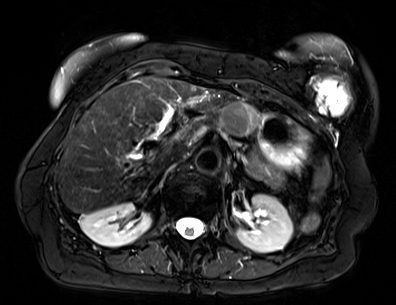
MRI abdomen, liver protocol, transverse image.
T2 fat-sat.
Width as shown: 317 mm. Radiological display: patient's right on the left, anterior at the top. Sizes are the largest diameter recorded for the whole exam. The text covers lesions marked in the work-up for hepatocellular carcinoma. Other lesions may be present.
Findings: Lesion of 3.2 cm in the liver. It is slightly brighter than the liver on T2.
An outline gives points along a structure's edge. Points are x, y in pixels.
The outline of the lesion runs through 238,102 253,107 257,112 256,125 250,132 243,135 232,133 225,126 222,115 222,111 226,107.
Impression: Reading of the full exam: LI-RADS LR-5. Tissue diagnosis: moderately differentiated HCC.